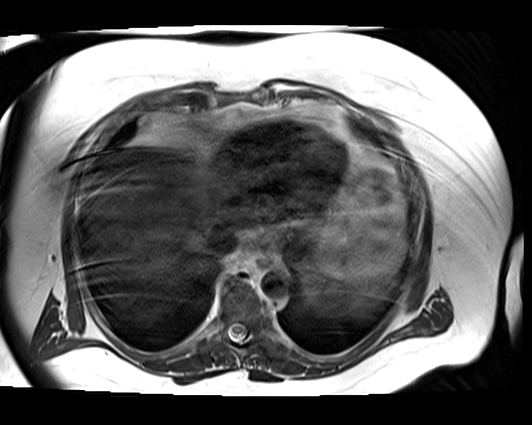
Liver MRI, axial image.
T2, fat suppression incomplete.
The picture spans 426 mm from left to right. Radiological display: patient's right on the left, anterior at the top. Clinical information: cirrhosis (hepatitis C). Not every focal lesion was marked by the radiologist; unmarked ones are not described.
Impression: This patient had no HCC.